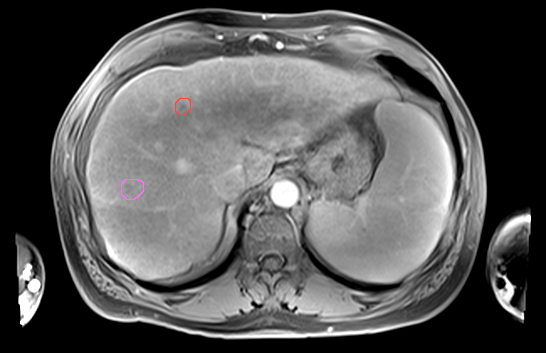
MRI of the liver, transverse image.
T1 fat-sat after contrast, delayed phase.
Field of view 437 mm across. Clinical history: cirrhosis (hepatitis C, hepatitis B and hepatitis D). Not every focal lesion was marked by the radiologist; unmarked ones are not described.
- Findings: An 18 mm segment VII nodule is seen. It shows subtle washout in the delayed phase. An enhancing capsule in the delayed phase was recorded for this lesion. This image shows a 12 mm segment IV nodule. It is darker than the liver in the delayed phase (washout). An enhancing capsule in the delayed phase was recorded for this lesion.
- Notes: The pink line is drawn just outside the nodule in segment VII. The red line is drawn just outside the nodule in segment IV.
- Impression: Whole exam. The nodule in segment VII: LR-5, HCC by imaging. The nodule in segment IV: LR-5, HCC by imaging.